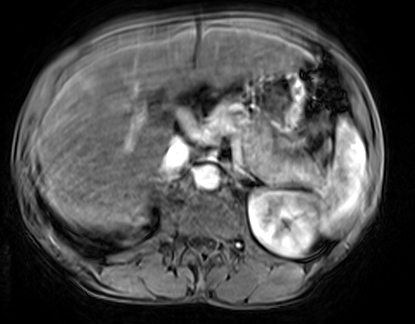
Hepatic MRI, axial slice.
Fat-suppressed T1, arterial phase.
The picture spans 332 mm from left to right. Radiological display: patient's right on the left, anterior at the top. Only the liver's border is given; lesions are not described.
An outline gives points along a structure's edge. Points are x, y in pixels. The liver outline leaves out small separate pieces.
Liver outline: 208,33 234,33 256,36 275,41 296,49 299,51 299,57 292,62 266,65 250,69 233,81 215,84 210,80 204,80 199,81 184,90 172,103 173,105 169,116 165,139 154,163 150,185 140,211 135,215 114,223 89,225 76,219 56,193 44,156 44,131 50,120 51,113 60,98 89,69 115,55 131,50 158,48 168,45 189,34 192,36 189,59 192,67 195,68 199,62 203,38.